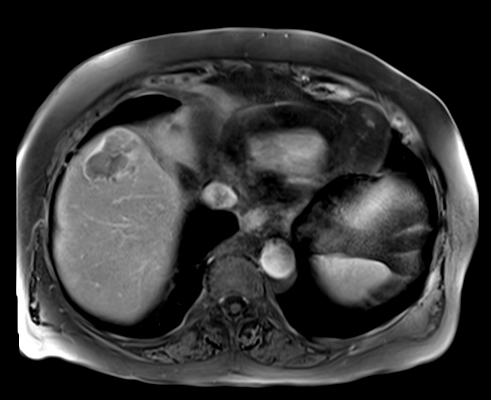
MRI of the liver, axial slice.
Delayed phase T1 with fat suppression.
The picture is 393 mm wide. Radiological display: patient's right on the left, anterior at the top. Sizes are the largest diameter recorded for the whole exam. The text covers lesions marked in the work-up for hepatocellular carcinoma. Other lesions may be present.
Reading: A 57 mm segment 8 mass is seen. It is darker than the liver in the delayed phase (washout) and has an enhancing capsule.
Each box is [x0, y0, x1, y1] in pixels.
Position of the mass: [83, 129, 141, 183].